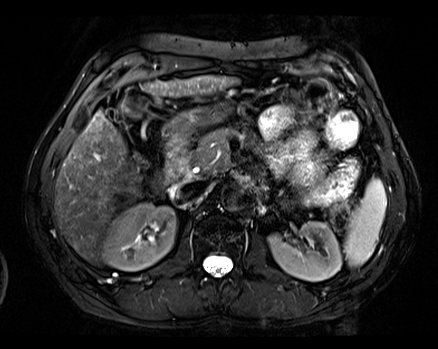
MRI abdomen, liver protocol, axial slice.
T2 fat-sat.
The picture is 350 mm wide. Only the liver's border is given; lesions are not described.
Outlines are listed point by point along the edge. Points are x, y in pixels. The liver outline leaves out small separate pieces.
The outline of the liver runs through 97,113 108,121 114,132 123,142 126,149 126,156 123,160 130,163 136,156 139,156 145,164 137,163 135,165 136,173 141,180 140,184 137,186 140,188 142,195 133,191 120,191 108,202 110,206 110,213 98,234 92,259 79,249 63,232 59,217 56,214 56,197 64,164 72,153 76,142 90,125. A separate part of the liver in this plane: 207,77 232,79 235,80 235,82 229,85 211,87 200,91 187,91 180,94 155,94 143,89 143,86 154,86 162,83 181,82.